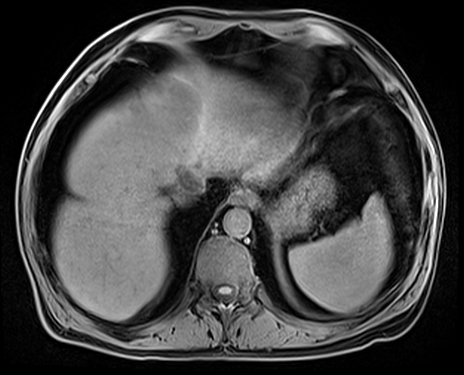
MRI abdomen, liver protocol, transverse image.
Fat-suppressed T1 before contrast.
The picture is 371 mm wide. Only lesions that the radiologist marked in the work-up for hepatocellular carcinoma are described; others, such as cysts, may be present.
{"impression": "No HCC was found on this exam. The liver is cirrhotic."}